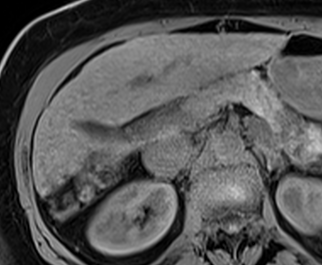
Hepatic MRI with extracellular contrast, eight axial images at one level of the liver.
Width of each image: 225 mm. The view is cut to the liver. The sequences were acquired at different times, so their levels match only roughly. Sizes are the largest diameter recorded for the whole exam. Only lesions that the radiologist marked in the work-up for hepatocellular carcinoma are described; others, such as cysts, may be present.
Image 1 of 8: Pre-contrast T1 with fat suppression. A 30 mm lesion in segment 5 is about isointense to the liver on pre-contrast T1.
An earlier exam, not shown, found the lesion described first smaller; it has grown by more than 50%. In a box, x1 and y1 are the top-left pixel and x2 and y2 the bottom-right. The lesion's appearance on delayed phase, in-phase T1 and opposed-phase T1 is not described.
Position of the lesion: x1=55 y1=142 x2=85 y2=173.
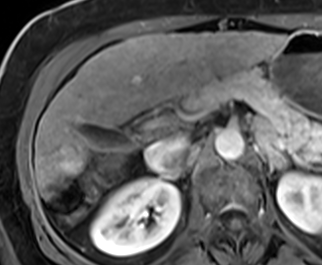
Image 2 of 8: Arterial phase T1 with fat suppression. The lesion is hyperenhancing in the arterial phase. The lesion lies within x1=60 y1=145 x2=84 y2=176.
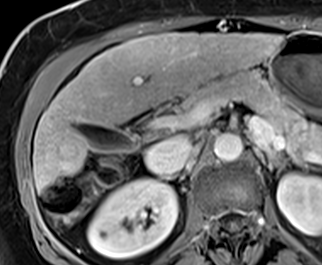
Image 3 of 8: Fat-suppressed T1, portal venous phase. The lesion does not wash out in the portal venous phase. Bounding box of the lesion: x1=58 y1=137 x2=86 y2=173.
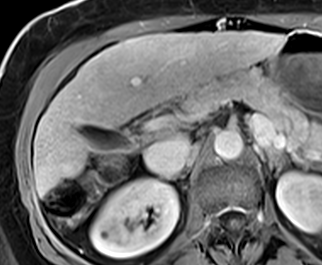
Image 4 of 8: T1 fat-sat after contrast, delayed phase.
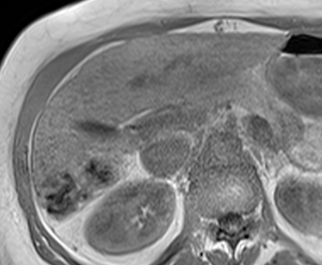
Image 5 of 8: T1 in-phase.
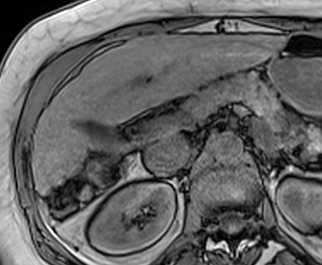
Image 6 of 8: T1 out-of-phase.
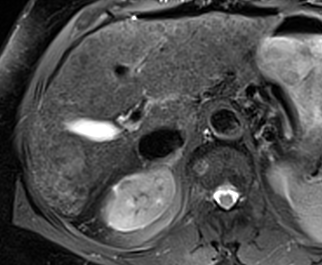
Image 7 of 8: Fat-suppressed T2. The lesion is slightly brighter than the liver on T2. The lesion lies within x1=59 y1=145 x2=84 y2=176.
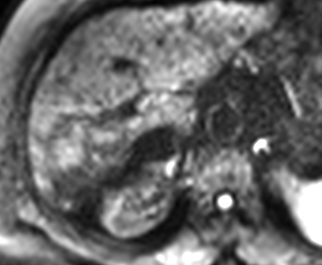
Image 8 of 8: DWI at high b-value (b = 800). The lesion has high signal on high b-value diffusion. The lesion lies within x1=55 y1=143 x2=84 y2=172.
Summary: Lesion of 30 mm in segment 5. LI-RADS LR-5. Biopsy showed well differentiated hepatocellular carcinoma.